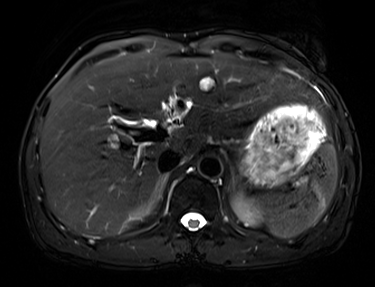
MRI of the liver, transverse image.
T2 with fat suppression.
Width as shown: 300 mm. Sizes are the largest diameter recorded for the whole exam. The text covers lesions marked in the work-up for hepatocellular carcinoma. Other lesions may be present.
Findings: A 1.4 cm segment V lesion is seen. It is brighter than the liver on T2. There is a lesion of 1.8 cm in segment II. It has high signal on T2.